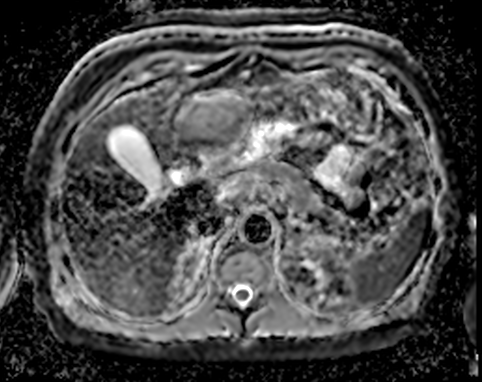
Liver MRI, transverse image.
Apparent diffusion coefficient map.
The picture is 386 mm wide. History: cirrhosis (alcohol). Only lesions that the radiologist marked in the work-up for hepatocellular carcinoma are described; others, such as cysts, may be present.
{"findings": "62 mm lesion in segments II and III. It is visible on the ADC map."}